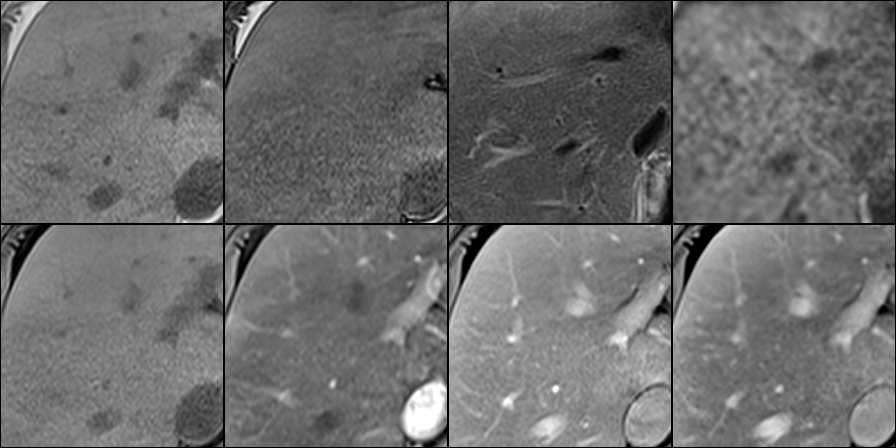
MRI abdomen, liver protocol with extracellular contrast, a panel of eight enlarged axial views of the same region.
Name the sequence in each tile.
Top row, left to right: in-phase T1; opposed-phase T1; fat-suppressed T2; high-b DWI. Bottom row: pre-contrast T1; arterial phase; portal venous phase; delayed phase.
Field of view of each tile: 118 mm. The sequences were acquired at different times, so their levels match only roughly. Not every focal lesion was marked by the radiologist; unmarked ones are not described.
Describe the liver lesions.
This patient had no HCC. The liver is cirrhotic.